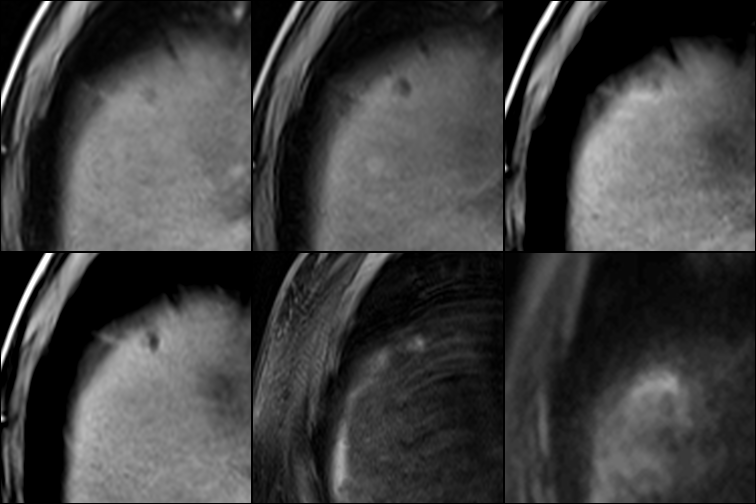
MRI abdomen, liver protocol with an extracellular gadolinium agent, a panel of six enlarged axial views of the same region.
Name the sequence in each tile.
Tiles from left to right. Upper row: pre-contrast T1; arterial phase; portal venous phase. Lower row: delayed phase; fat-suppressed T2; high-b DWI.
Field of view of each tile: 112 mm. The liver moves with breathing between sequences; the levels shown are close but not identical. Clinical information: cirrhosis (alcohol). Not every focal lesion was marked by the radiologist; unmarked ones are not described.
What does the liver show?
There is an observation of 9 mm in segment VIII. It enhances more than the liver in the arterial phase. It is not visible on pre-contrast T1.
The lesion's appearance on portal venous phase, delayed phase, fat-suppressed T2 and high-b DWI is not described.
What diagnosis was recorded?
9 mm observation in segment VIII. LI-RADS LR-4. Recorded as a presumed dysplastic nodule; not diagnosed as HCC.